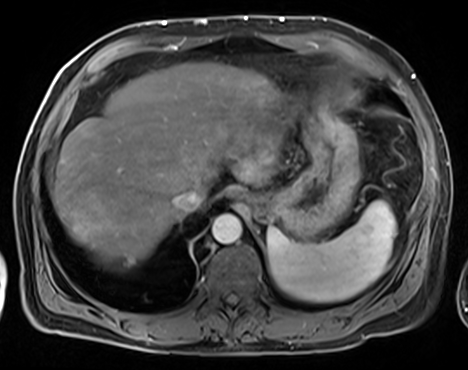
MRI of the liver, transverse image.
Arterial phase T1 with fat suppression.
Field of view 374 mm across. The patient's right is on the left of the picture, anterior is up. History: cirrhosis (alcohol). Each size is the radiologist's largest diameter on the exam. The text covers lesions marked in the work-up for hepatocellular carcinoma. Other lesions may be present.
Description: A 1.5 cm observation in segment 7 is seen. It is about isointense to the liver in the arterial phase.
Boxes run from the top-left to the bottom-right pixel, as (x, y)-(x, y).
Bounding box of the observation: (122, 255)-(135, 267).
Conclusion: With all sequences, the radiologist's category is LR-2 (probably benign). Recorded as a hemangioma.